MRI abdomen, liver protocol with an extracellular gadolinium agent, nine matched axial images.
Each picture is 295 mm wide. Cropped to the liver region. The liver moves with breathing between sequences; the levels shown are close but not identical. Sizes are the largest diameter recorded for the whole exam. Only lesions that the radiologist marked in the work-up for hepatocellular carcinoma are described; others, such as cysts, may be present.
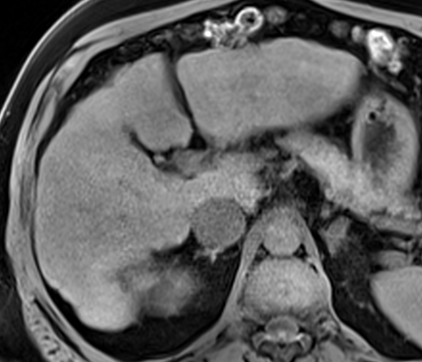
(1/9) Fat-suppressed T1 before contrast. The lesion of 32 mm in segment 6 cannot be told from the liver on pre-contrast T1.
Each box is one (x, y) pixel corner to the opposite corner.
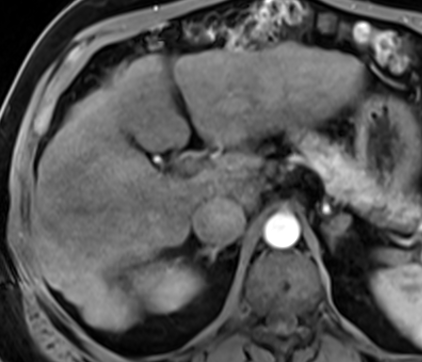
(2/9) Arterial phase, first of three in one breath-hold.
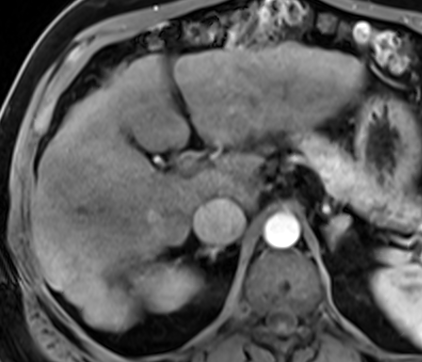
(3/9) Second of three arterial acquisitions.
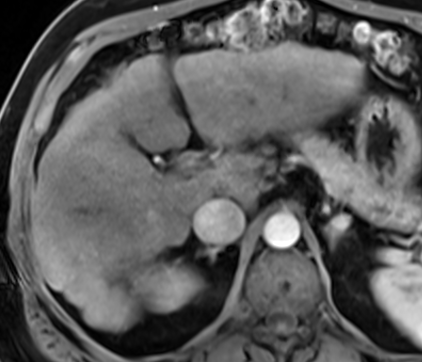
(4/9) Arterial phase, third of three in one breath-hold. The lesion shows arterial phase hyperenhancement. Bounding box of the lesion: (139, 213) to (164, 242).
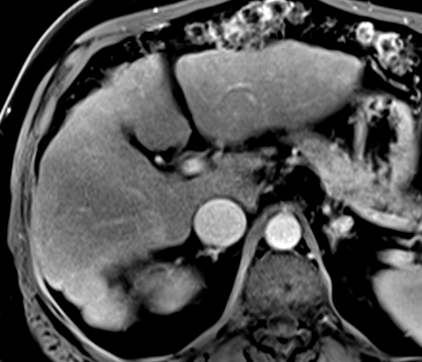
(5/9) Fat-suppressed T1, portal venous phase. The lesion does not wash out in the portal venous phase and has a non-enhancing capsule. Position of the lesion: (138, 210) to (166, 245).
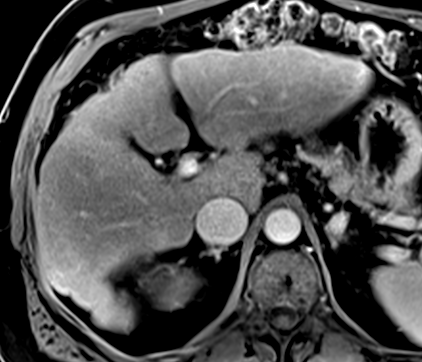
(6/9) T1 fat-sat after contrast, delayed phase. The lesion is about isointense to the liver in the delayed phase. Position of the lesion: (141, 211) to (167, 248).
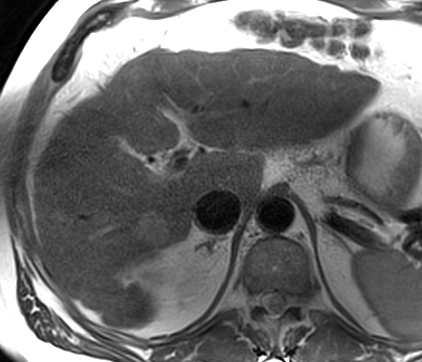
(7/9) T2, fat suppression incomplete. The lesion is slightly brighter than the liver on T2. Bounding box of the lesion: (138, 216) to (167, 246).
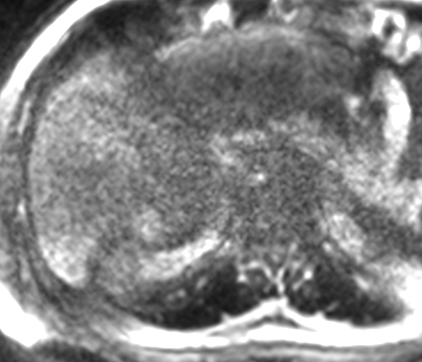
(8/9) DWI at high b-value, b800. The lesion is hyperintense on high b-value diffusion. Bounding box of the lesion: (137, 210) to (161, 238).
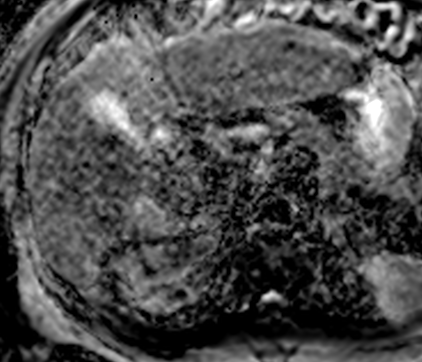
(9/9) Apparent diffusion coefficient map. The lesion can be seen on the ADC map. The lesion lies within (135, 195) to (168, 235).
FINDINGS: An enhancing capsule in the delayed phase was recorded for this lesion. Washout in the delayed phase was recorded for this lesion and is subtle at most on these images.
Summary: Lesion of 32 mm in segment 6. Major LI-RADS features recorded: arterial phase hyperenhancement, washout and an enhancing capsule. LR-5 (definitely HCC). Diagnosed as hepatocellular carcinoma on imaging.